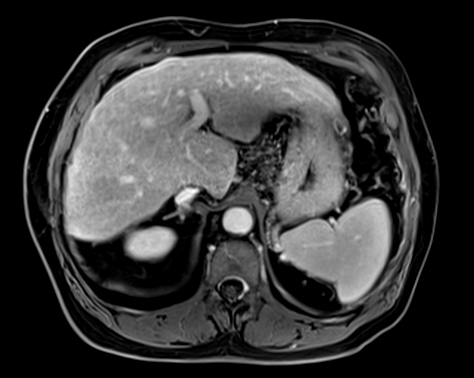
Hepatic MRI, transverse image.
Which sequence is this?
T1 fat-sat after contrast, delayed phase.
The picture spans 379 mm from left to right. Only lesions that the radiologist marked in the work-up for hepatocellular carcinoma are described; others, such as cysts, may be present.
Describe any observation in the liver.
This image shows a mass of 63 mm in segments V, VI, VII and VIII. It shows no washout in the delayed phase and has no enhancing capsule. It is cut away from its widest part here.
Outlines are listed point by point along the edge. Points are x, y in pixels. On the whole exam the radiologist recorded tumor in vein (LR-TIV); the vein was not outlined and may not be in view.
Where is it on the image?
Outline of the mass: 84,147 95,147 101,153 101,168 95,169 95,181 91,181 89,183 72,184 71,172 74,169 74,159 78,152.
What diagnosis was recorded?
Biopsy showed hepatocellular carcinoma.